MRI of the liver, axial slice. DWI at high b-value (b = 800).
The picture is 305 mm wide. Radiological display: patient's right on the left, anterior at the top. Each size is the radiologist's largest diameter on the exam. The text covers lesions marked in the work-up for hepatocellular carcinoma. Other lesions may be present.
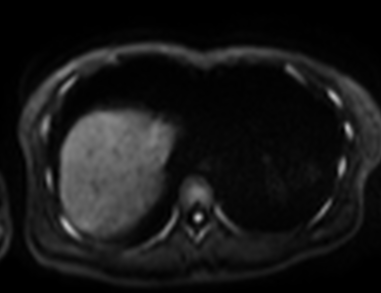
No HCC was found on this exam. The liver is cirrhotic.